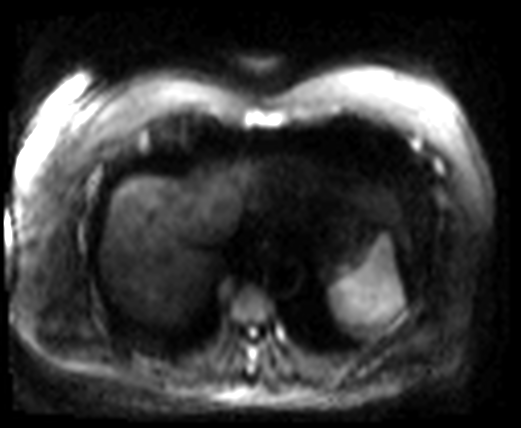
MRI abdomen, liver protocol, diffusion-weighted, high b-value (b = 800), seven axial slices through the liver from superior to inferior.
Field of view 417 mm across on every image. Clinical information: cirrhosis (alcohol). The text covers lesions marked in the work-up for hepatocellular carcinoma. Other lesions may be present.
Image 1 of 7
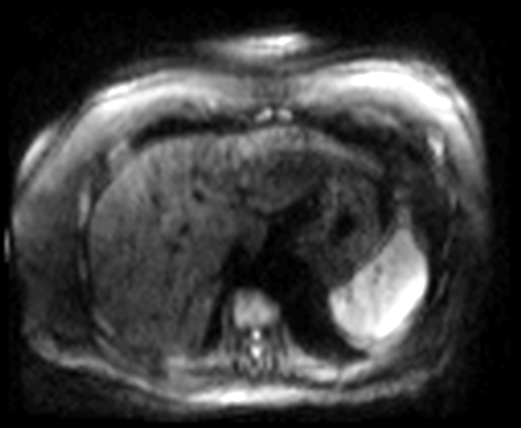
Image 2 of 7
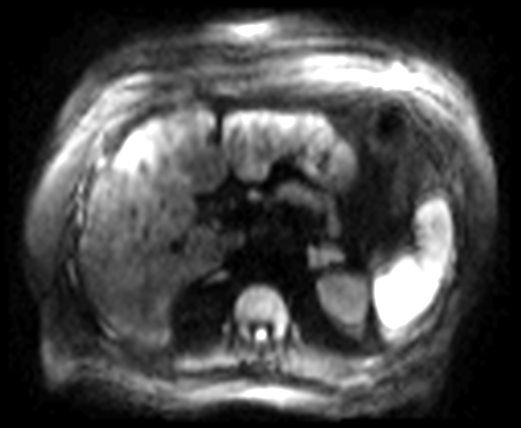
Image 3 of 7: A 25 mm lesion in segment 3 is slightly brighter than the liver on high b-value diffusion.
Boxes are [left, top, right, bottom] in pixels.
The lesion in segment 3 lies within [243, 160, 266, 179].
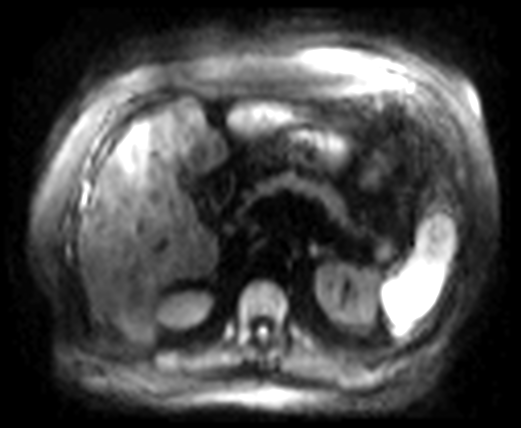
Image 4 of 7
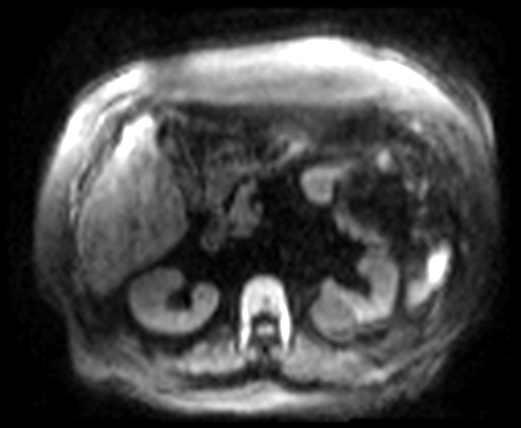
Image 5 of 7
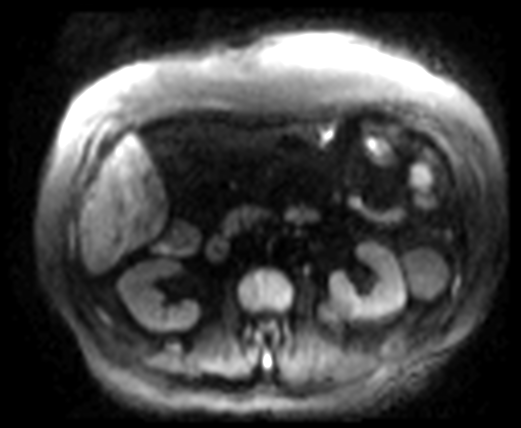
Image 6 of 7
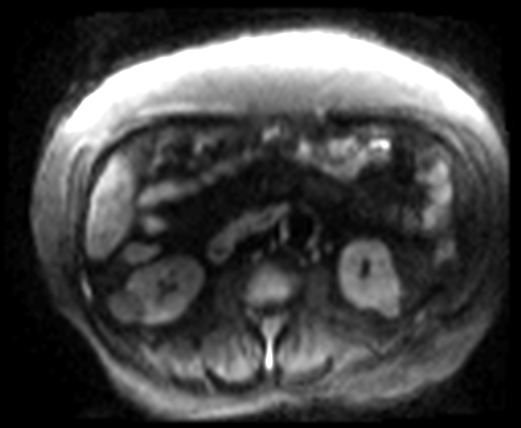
Image 7 of 7
FINDINGS: The 14 mm segment 5 lesion is not visible on high b-value diffusion. The 17 mm lesion in segment 6 has no correlate on high b-value diffusion. The 15 mm lesion in segment 4 cannot be told from the liver on high b-value diffusion. The 11 mm segment 7 lesion is not visible on high b-value diffusion.
Summary: Marked on the whole exam (five): 14 mm segment 5 lesion, LR-5, HCC by imaging; 15 mm segment 4 lesion, LR-4, presumed dysplastic nodule; 17 mm lesion in segment 6, LR-5, HCC by imaging; 25 mm segment 3 lesion, LR-5, HCC by imaging; 11 mm lesion in segment 7, LR-3, presumed dysplastic nodule. Multiple tumors, early stage by the Barcelona criteria. Background liver as recorded for the exam: moderate cirrhotic distortion and varices as a sign of portal hypertension.